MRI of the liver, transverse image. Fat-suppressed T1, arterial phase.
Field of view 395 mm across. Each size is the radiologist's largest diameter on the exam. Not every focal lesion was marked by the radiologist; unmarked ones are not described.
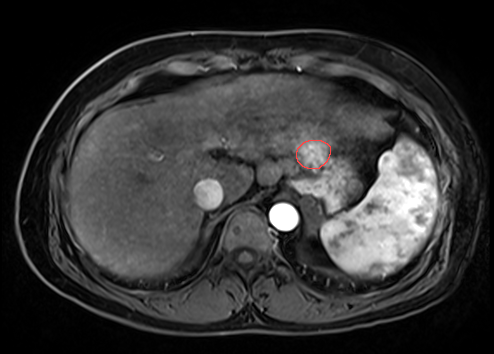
This image shows a 37 mm segment II lesion. It is hyperenhancing in the arterial phase. This slice passes off its center.
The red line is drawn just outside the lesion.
Reading of the full exam: LR-5 (definitely HCC). HCC by imaging criteria.